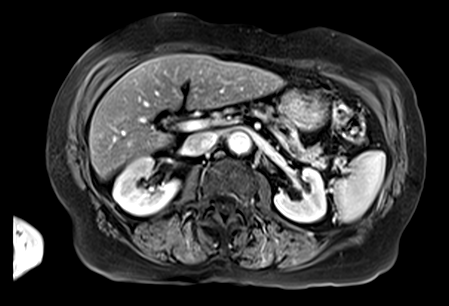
Hepatic MRI, axial slice.
Fat-suppressed T1, portal venous phase.
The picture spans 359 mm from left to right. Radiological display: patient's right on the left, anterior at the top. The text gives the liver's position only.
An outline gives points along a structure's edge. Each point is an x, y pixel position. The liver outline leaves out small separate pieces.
The outline of the liver runs through (170, 56) (209, 56) (217, 62) (239, 63) (251, 68) (267, 69) (282, 78) (284, 80) (284, 84) (276, 92) (268, 95) (230, 102) (223, 105) (209, 105) (207, 107) (187, 110) (187, 91) (189, 85) (185, 82) (181, 86) (181, 98) (177, 105) (167, 107) (157, 115) (162, 124) (163, 130) (166, 133) (174, 135) (178, 142) (166, 148) (146, 148) (144, 150) (137, 151) (119, 167) (111, 182) (101, 181) (96, 172) (93, 158) (90, 157) (90, 129) (93, 124) (93, 117) (95, 115) (96, 105) (99, 99) (117, 80) (134, 66) (149, 60) (161, 59) (163, 57).